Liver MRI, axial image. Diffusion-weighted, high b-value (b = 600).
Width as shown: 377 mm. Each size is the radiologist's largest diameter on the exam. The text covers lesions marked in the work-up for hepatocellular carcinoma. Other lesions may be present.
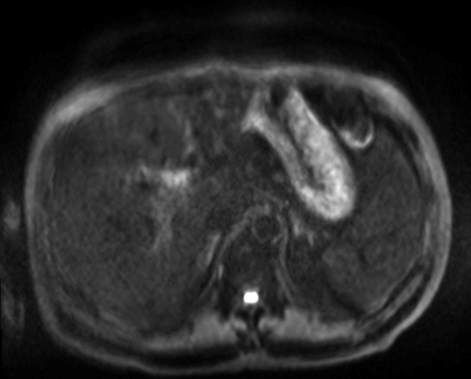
- Impression: No HCC was found on this exam. No cirrhosis was recorded.